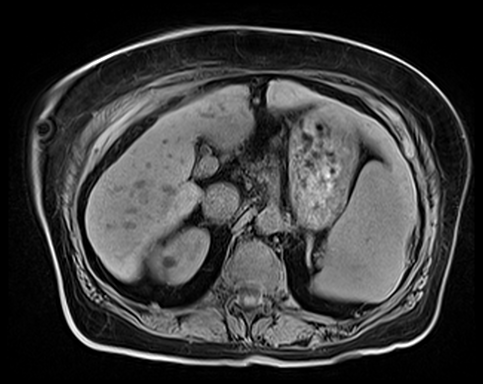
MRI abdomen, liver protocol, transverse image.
Fat-suppressed T1 before contrast.
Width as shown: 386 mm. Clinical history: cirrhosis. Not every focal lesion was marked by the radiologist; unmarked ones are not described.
{"findings": "This image shows a mass of 44 mm in segment IV. It is darker than the liver on pre-contrast T1.",
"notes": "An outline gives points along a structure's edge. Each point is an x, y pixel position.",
"position": "The outline of the mass runs through (240, 113) (245, 113) (249, 117) (248, 134) (242, 140) (233, 144) (222, 144) (216, 141) (212, 137) (212, 129) (215, 123) (219, 119) (227, 117) (231, 114).", "impression": "On the whole exam it was read as LR-5, definitely HCC. Diagnosed as hepatocellular carcinoma on imaging."}